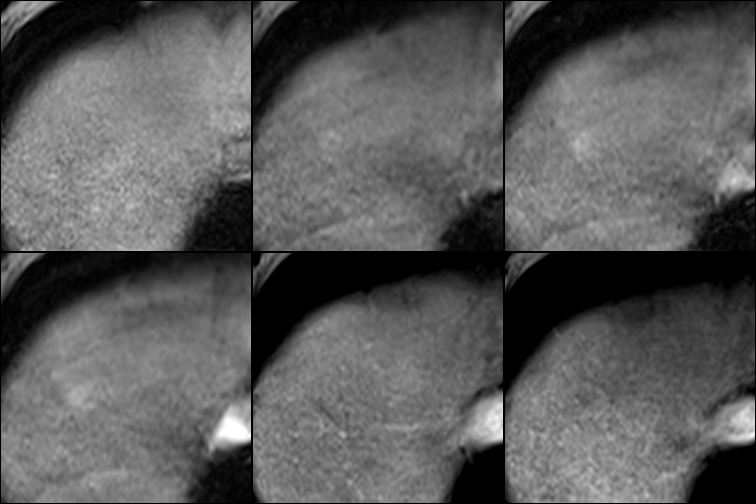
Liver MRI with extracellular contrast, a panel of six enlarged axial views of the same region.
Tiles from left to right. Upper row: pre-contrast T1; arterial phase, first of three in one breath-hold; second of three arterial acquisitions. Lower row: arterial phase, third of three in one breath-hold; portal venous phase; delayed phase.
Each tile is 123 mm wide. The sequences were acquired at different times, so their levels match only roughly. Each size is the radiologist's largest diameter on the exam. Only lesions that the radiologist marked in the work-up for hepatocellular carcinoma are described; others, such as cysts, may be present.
- Findings: This image shows a 1.4 cm segment 8 observation. It is hyperenhancing in the arterial phase. It is darker than the liver in the delayed phase (washout) and shows no capsule. It has no correlate on pre-contrast T1 or in the portal venous phase.
- Impression: Observation of 1.4 cm in segment 8. LI-RADS LR-4. The major features alone would give LR-5; the radiologist chose one step lower. Recorded as a presumed dysplastic nodule; not diagnosed as HCC.